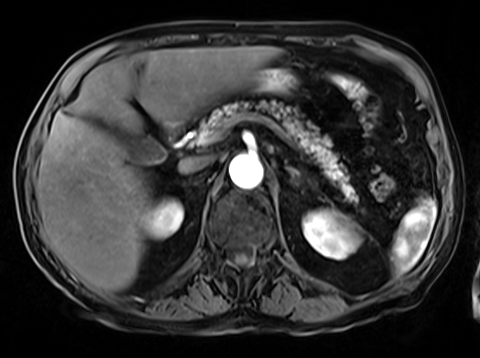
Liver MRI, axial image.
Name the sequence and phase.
Fat-suppressed T1, arterial phase.
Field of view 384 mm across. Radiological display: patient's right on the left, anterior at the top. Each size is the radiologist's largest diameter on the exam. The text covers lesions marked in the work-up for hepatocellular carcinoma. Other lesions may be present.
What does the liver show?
No hepatocellular carcinoma was diagnosed in this patient. The liver is cirrhotic.